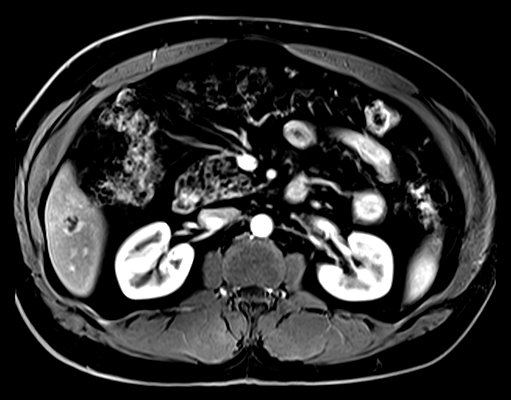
MRI abdomen, liver protocol, axial image.
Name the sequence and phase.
Portal venous phase T1 with fat suppression.
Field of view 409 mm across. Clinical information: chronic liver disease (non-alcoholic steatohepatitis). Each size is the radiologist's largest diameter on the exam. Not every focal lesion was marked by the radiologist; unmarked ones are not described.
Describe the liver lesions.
No hepatocellular carcinoma was diagnosed in this patient.
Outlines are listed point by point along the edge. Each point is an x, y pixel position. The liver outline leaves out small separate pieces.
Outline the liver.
Liver outline: 68,164 75,172 76,187 86,197 89,204 97,211 103,225 103,243 101,245 100,256 98,258 97,274 94,282 87,292 79,292 66,283 51,262 51,254 49,252 49,235 46,228 46,207 59,174.